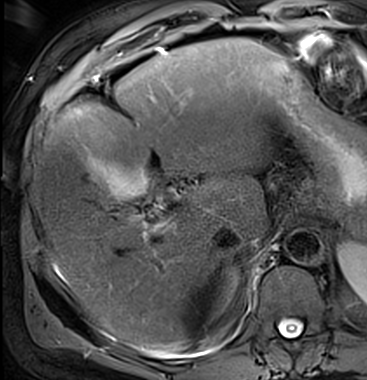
MRI of the liver with extracellular contrast, one level of the liver on seven sequences.
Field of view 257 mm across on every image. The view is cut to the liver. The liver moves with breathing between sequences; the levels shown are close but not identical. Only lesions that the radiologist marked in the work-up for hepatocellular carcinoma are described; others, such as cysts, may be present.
1. T2 with fat suppression. A lesion of 3.2 cm in segment 4 is slightly brighter than the liver on T2.
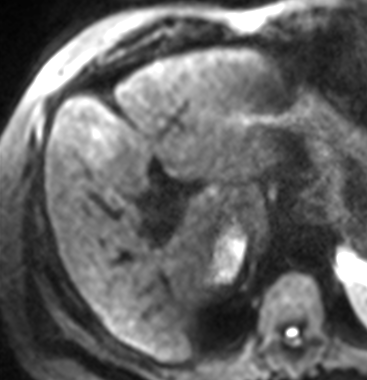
2. Diffusion-weighted, high b-value (b = 800 s/mm²). The lesion is mildly hyperintense on high b-value diffusion.
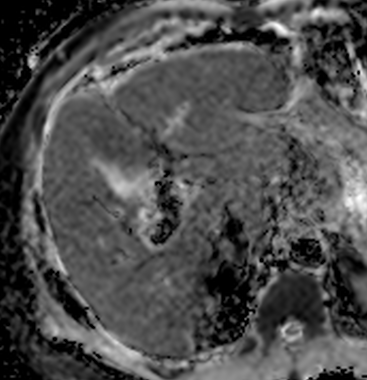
3. ADC map. The lesion has a lower ADC than the liver.
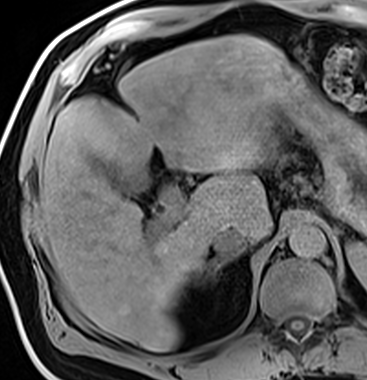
4. Pre-contrast T1 with fat suppression. The lesion can be seen on pre-contrast T1.
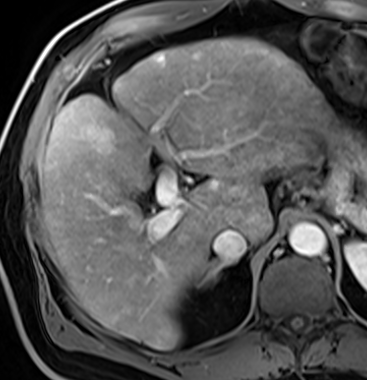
5. Arterial phase T1 with fat suppression. The lesion enhances more than the liver in the arterial phase.
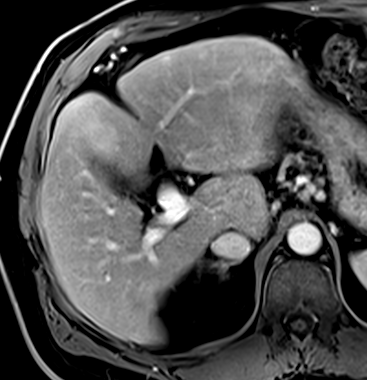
6. T1 fat-sat after contrast, portal venous phase. The lesion remains hyperintense to the liver in the portal venous phase without washout.
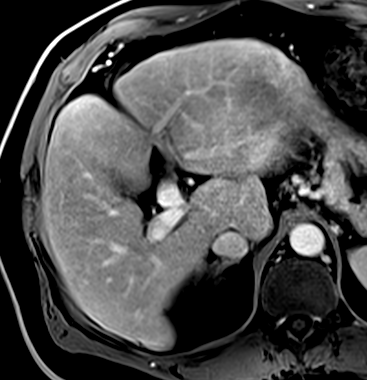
7. Fat-suppressed T1, delayed phase. The lesion is partly darker than the liver in the delayed phase (subtle washout).
Description: The radiologist also recorded an enhancing capsule in the delayed phase.
IMPRESSION: 3.2 cm lesion in segment 4. LR-5 (definitely HCC). Diagnosed as hepatocellular carcinoma on imaging.